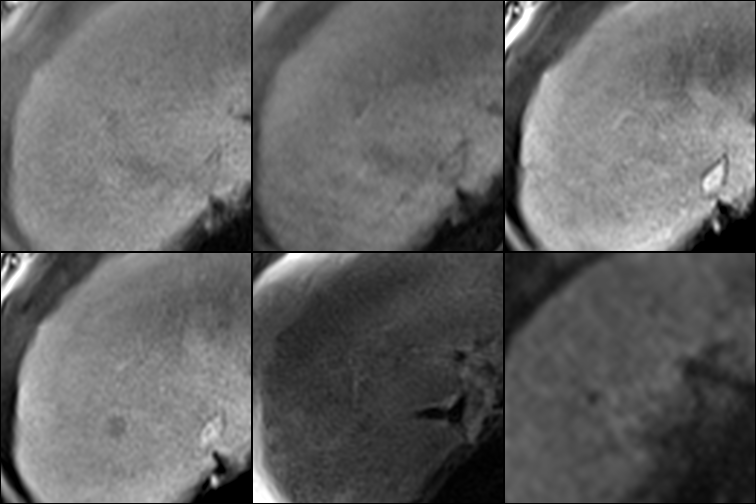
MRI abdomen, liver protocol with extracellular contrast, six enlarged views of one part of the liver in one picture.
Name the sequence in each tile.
Top row, left to right: pre-contrast T1; arterial phase; portal venous phase. Bottom row: delayed phase; fat-suppressed T2; high-b DWI.
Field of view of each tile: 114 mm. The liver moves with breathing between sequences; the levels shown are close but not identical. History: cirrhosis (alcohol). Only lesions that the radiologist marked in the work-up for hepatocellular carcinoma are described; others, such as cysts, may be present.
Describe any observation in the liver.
There is a nodule of 15 mm in segment VII. It has nearly the same signal as the liver on pre-contrast T1. It is about isointense to the liver in the arterial phase. It is about isointense to the liver in the portal venous phase. It shows washout in the delayed phase. It is about isointense to the liver on T2. It cannot be told from the liver on high b-value diffusion. The radiologist also recorded an enhancing capsule in the delayed phase. Arterial phase hyperenhancement was recorded for this lesion but is not obvious on these views.
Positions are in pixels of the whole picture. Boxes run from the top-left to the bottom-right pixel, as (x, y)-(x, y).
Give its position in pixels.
On the fat-suppressed T2 tile, the nodule lies within (361, 414)-(381, 437).
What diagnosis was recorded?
15 mm nodule in segment VII. LI-RADS category LR-5 (definitely HCC). Biopsy: moderately differentiated hepatocellular carcinoma.